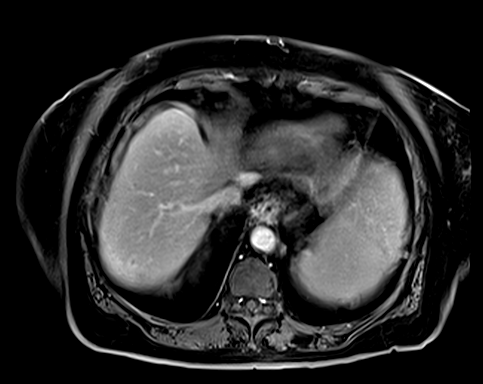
Liver MRI, axial image.
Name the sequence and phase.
T1 fat-sat after contrast, portal venous phase.
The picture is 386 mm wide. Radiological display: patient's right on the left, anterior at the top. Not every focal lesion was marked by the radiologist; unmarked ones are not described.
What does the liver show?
This image shows a nodule of 12 mm in segment 7. It does not wash out in the portal venous phase and is bordered by an enhancing capsule.
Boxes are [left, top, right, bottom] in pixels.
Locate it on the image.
The nodule lies within [129, 256, 137, 269].
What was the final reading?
On the whole exam it was read as LR-4, probably HCC. The radiologist's working diagnosis was a dysplastic nodule.